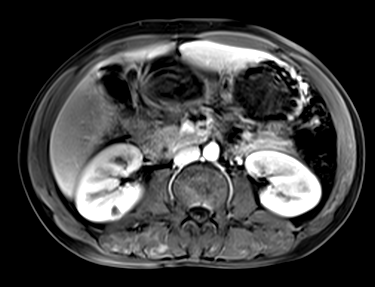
Liver MRI, axial slice.
Portal venous phase T1 with fat suppression.
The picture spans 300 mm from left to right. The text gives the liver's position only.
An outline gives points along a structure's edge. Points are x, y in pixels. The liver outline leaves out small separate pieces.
The liver's border passes through (148, 43) (172, 43) (172, 52) (163, 58) (143, 59) (133, 64) (104, 64) (101, 68) (101, 87) (109, 101) (122, 111) (122, 118) (115, 126) (109, 137) (86, 163) (70, 200) (62, 187) (58, 171) (53, 163) (49, 147) (49, 127) (67, 103) (68, 99) (80, 87) (93, 68) (110, 50). A separate part of the liver in this plane: (191, 43) (207, 43) (218, 47) (257, 50) (260, 53) (263, 53) (263, 55) (258, 55) (257, 58) (243, 67) (232, 68) (230, 70) (212, 70) (210, 68) (195, 67) (184, 62) (179, 54) (179, 49) (184, 44).